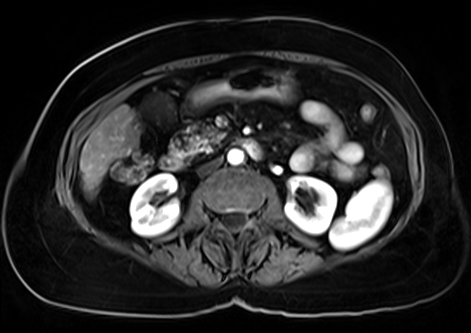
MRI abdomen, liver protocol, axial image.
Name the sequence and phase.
T1 fat-sat after contrast, arterial phase.
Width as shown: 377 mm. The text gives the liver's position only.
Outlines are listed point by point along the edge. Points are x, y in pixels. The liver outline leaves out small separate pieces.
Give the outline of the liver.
The outline of the liver runs through 123,106 126,106 132,111 141,124 138,146 131,149 128,153 116,156 111,160 95,187 93,189 88,189 86,175 82,169 82,157 85,148 97,129 112,113.